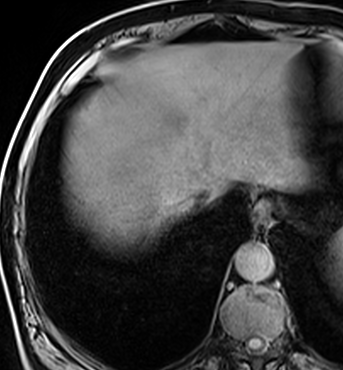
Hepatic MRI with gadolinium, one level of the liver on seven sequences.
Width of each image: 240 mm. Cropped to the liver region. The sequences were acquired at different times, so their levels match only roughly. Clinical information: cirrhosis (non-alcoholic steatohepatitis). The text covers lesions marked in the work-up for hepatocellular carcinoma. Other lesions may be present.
(1/7) Pre-contrast T1 with fat suppression.
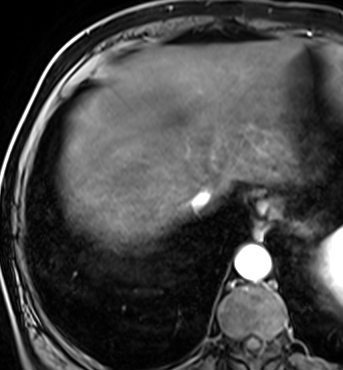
(2/7) T1 fat-sat after contrast, arterial phase.
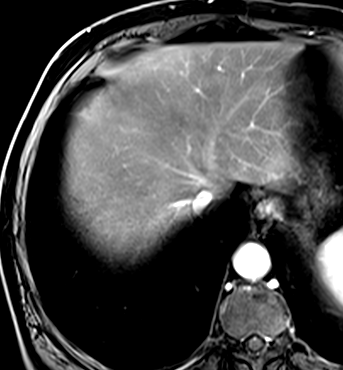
(3/7) Portal venous phase T1 with fat suppression.
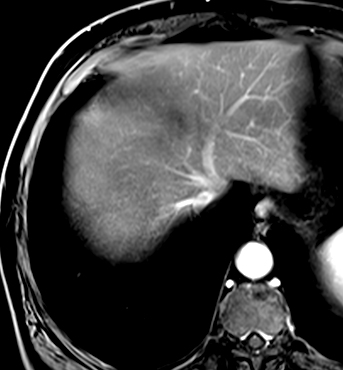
(4/7) T1 fat-sat after contrast, delayed phase.
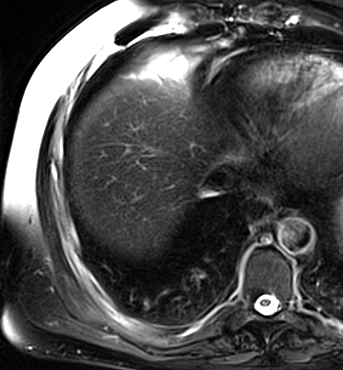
(5/7) Fat-suppressed T2.
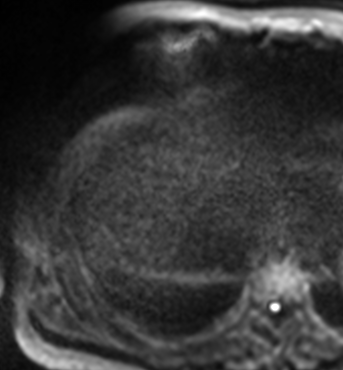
(6/7) Diffusion-weighted, high b-value (b = 800 s/mm²).
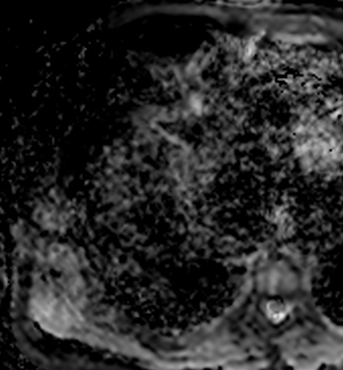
(7/7) ADC map.
- Impression: No hepatocellular carcinoma was diagnosed in this patient.